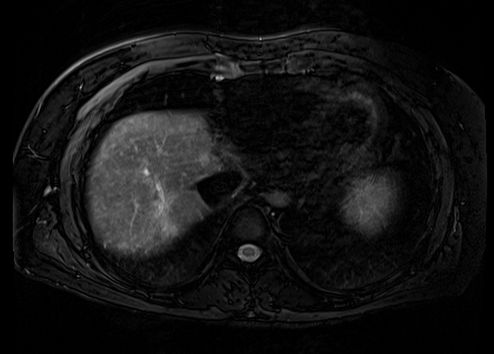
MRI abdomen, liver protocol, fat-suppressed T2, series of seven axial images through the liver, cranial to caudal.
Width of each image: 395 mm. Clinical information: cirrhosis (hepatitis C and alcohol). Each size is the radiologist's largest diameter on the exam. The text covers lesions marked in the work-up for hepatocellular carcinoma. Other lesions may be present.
(1/7) An observation of 12 mm in segment 4 is hyperintense on T2.
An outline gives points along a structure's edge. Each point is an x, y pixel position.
The outline of the observation in segment 4 runs through (203, 154) (205, 154) (209, 159) (209, 162) (206, 166) (202, 165) (200, 160) (200, 157).
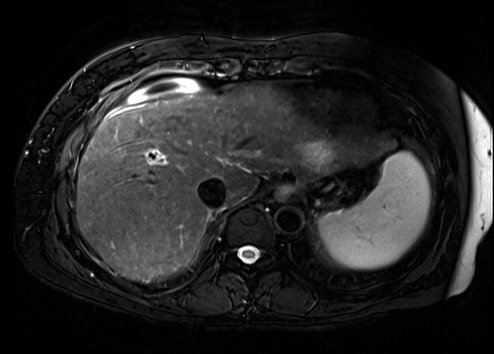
(2/7) A 37 mm observation in segment 2 is brighter than the liver on T2. Outline of the observation in segment 2: (319, 141) (325, 141) (338, 159) (337, 168) (329, 173) (318, 172) (304, 164) (299, 157) (300, 144) (305, 142) (314, 143).
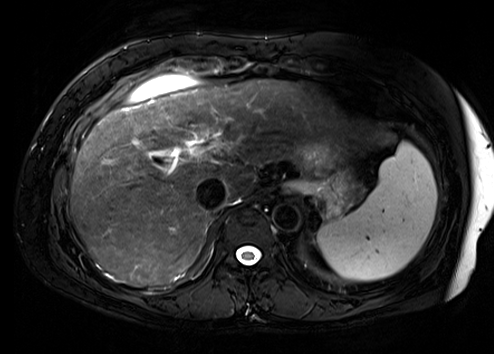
(3/7) A 9 mm observation in segment 8 is slightly brighter than the liver on T2. The outline of the observation in segment 8 runs through (136, 125) (139, 125) (141, 128) (141, 131) (138, 134) (136, 134) (133, 130). The observation in segment 2 is seen again. The outline of the observation in segment 2 runs through (310, 144) (320, 144) (326, 146) (329, 149) (332, 161) (330, 167) (324, 167) (320, 165) (315, 166) (312, 169) (307, 169) (305, 167) (301, 148).
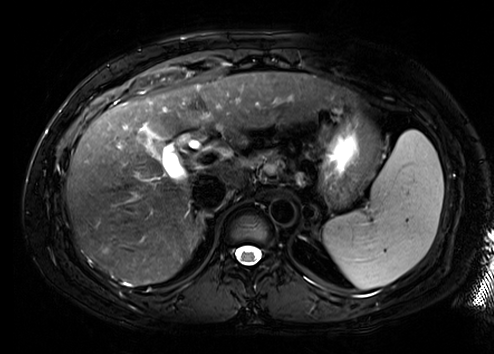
(4/7) A 6 mm observation in segment 6 is hyperintense on T2.
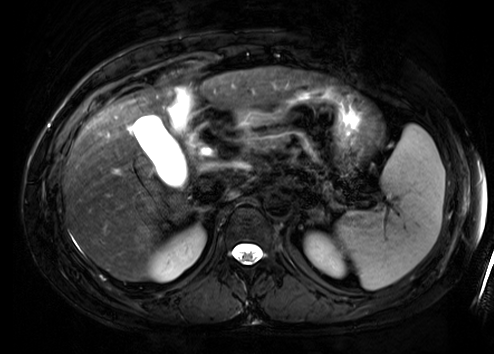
(5/7)
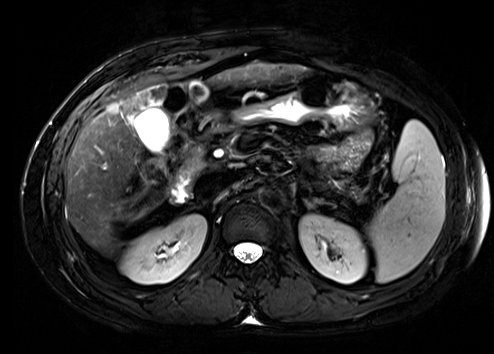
(6/7) A 12 mm observation in segment 5 has high signal on T2. The outline of the observation in segment 5 runs through (114, 103) (117, 104) (118, 114) (110, 113) (107, 110) (108, 105).
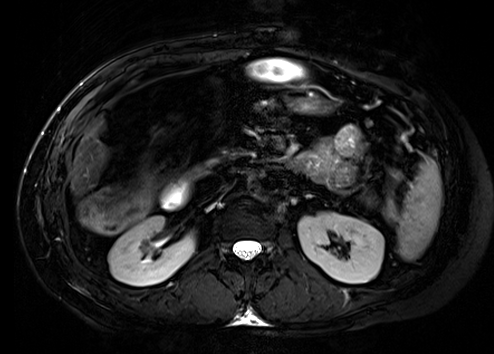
(7/7)
Summary: Marked on the whole exam (five): 12 mm observation in segment 4, LR-4, presumed dysplastic nodule; 9 mm segment 8 observation, LR-4, presumed dysplastic nodule; 37 mm segment 2 observation, LR-5, HCC by imaging; 12 mm observation in segment 5, LR-5, HCC by imaging; observation of 6 mm in segment 6, LR-4, presumed dysplastic nodule. Multiple tumors, beyond early stage by the Barcelona criteria. Background liver as recorded for the exam: mild cirrhotic distortion and varices as a sign of portal hypertension.